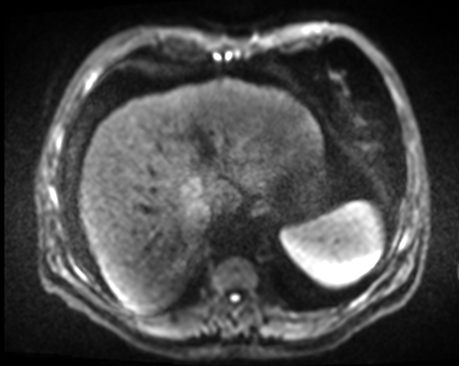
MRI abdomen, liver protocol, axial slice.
DWI at high b-value, b800.
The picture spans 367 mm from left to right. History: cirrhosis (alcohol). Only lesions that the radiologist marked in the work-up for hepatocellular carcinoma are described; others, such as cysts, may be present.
{"findings": "There is a 24 mm segment VIII lesion. It is brighter than the liver on high b-value diffusion. A 28 mm segment VIII lesion is seen. It is brighter than the liver on high b-value diffusion. This slice passes off its center."}